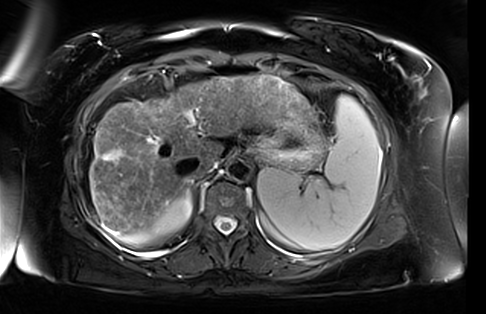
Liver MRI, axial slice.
T2 with fat suppression.
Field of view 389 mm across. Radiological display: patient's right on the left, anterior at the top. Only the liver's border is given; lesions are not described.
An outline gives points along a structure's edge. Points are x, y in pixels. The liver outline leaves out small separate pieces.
Liver outline: 259,76 270,77 305,99 306,104 303,109 274,122 258,122 256,124 247,125 244,121 228,133 218,133 215,131 213,133 202,134 198,137 198,140 201,143 215,143 220,147 217,153 212,158 206,169 201,174 187,180 166,201 157,215 149,223 135,229 116,229 108,226 103,221 97,207 96,198 91,189 91,171 97,160 97,134 102,123 114,108 123,105 159,103 175,96 184,88 189,88 201,82.